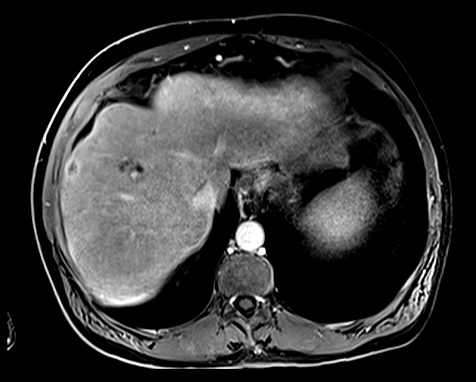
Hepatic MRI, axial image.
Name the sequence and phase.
T1 fat-sat after contrast, delayed phase.
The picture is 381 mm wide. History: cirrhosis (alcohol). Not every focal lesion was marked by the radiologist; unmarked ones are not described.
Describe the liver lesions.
A 1.5 cm lesion in segment 8 is seen. It washes out in the delayed phase and has an enhancing capsule.
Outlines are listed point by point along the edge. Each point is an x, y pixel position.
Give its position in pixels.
The outline of the lesion runs through 72,158 77,160 79,163 79,172 75,177 70,178 65,173 65,168 67,163.
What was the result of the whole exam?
On the whole exam it was read as LI-RADS category LR-5 (definitely HCC). HCC by imaging criteria.